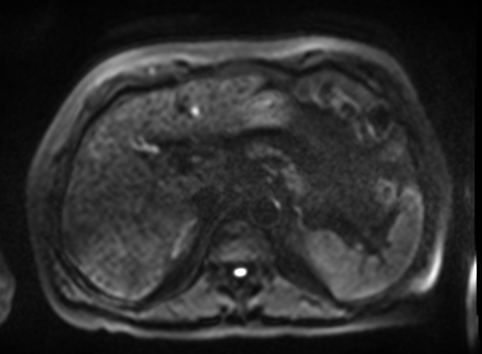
Hepatic MRI, transverse image.
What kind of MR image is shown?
DWI at high b-value (b = 800).
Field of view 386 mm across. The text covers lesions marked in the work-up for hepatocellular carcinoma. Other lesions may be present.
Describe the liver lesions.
There is a 10 mm observation in segment III. It is much brighter than the liver on high b-value diffusion.
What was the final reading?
With all sequences, the radiologist's category is LI-RADS category LR-5 (definitely HCC). Diagnosed as hepatocellular carcinoma on imaging.